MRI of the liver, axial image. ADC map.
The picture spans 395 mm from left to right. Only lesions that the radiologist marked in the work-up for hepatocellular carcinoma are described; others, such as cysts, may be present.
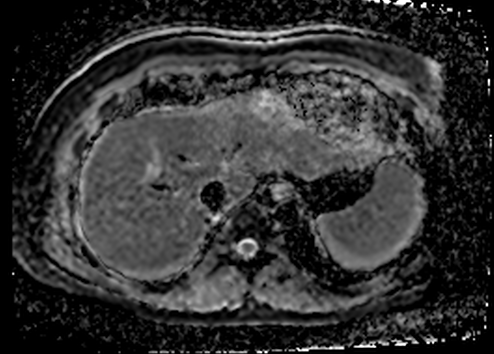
- Findings: There is a 37 mm lesion in segment II. It can be seen on the ADC map.
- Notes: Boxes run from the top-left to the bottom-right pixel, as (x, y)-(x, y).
- Position: The lesion lies within (285, 142)-(328, 175).